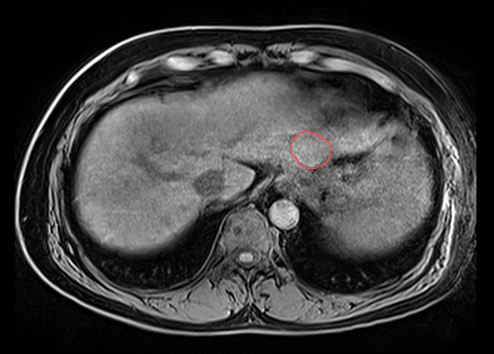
MRI of the liver, transverse image.
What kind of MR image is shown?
Pre-contrast T1 with fat suppression.
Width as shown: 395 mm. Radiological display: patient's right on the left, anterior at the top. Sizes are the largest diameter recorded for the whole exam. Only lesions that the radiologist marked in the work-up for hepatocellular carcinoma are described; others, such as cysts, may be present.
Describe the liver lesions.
37 mm segment 2 lesion. It is about isointense to the liver on pre-contrast T1.
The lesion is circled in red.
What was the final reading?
On the whole exam it was read as LI-RADS LR-5. Diagnosed as hepatocellular carcinoma on imaging.